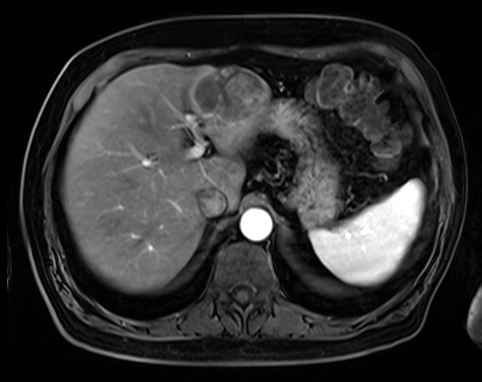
MRI of the liver, axial image.
T1 fat-sat after contrast, arterial phase.
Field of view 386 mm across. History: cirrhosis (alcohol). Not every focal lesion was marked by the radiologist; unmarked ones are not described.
{"findings": "A 62 mm lesion in segments 2 and 3 is seen. It is darker than the liver in the arterial phase. The radiologist also recorded arterial phase hyperenhancement, which is hard to see on this image.", "impression": "On the whole exam it was read as LI-RADS category LR-5 (definitely HCC). HCC by imaging criteria."}